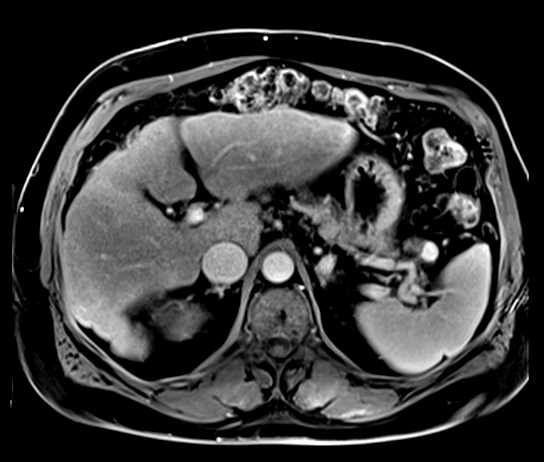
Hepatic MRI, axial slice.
T1 fat-sat after contrast, delayed phase.
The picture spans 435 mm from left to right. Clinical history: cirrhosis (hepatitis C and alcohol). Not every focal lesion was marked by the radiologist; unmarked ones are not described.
Reading: A 3.2 cm mass in segment 6 is seen. It is about isointense to the liver in the delayed phase. An enhancing capsule in the delayed phase was recorded for this lesion. Washout in the delayed phase was recorded for this lesion and is subtle at most on this image.
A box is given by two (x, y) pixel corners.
The mass lies within (154, 254)-(177, 286).